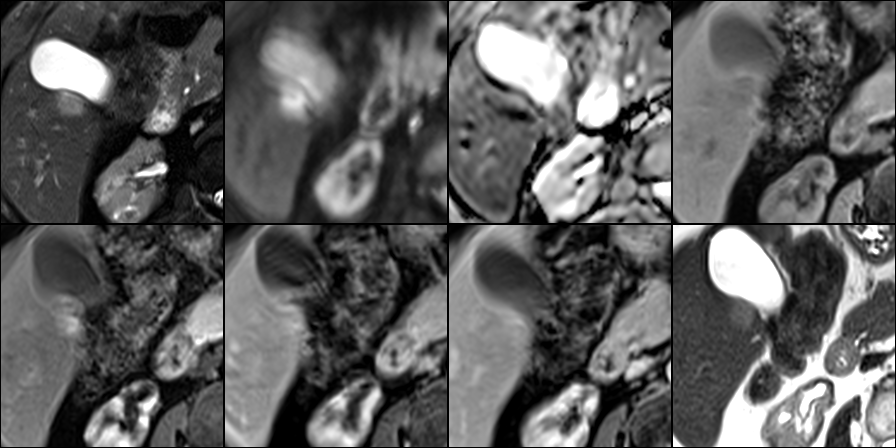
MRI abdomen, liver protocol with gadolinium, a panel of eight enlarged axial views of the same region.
Tiles from left to right. Upper row: fat-suppressed T2; high-b DWI; ADC map; pre-contrast T1. Lower row: arterial phase; portal venous phase; delayed phase; T2 HASTE.
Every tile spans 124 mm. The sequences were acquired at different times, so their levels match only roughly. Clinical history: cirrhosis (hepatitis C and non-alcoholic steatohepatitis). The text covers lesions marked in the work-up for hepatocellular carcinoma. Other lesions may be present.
Reading: There is a lesion of 18 mm in segment 5. It is slightly brighter than the liver on T2. It is much brighter than the liver on high b-value diffusion. It has low signal on pre-contrast T1. It is hyperenhancing in the arterial phase. It stays brighter than the liver in the portal venous phase (no washout) and shows no capsule. It has nearly the same signal as the liver in the delayed phase.
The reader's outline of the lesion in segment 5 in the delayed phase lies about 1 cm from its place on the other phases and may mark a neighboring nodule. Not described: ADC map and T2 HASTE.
Summary: 18 mm lesion in segment 5. Major LI-RADS features recorded: arterial phase hyperenhancement and washout. LR-5, definitely HCC. Diagnosed as hepatocellular carcinoma on imaging.